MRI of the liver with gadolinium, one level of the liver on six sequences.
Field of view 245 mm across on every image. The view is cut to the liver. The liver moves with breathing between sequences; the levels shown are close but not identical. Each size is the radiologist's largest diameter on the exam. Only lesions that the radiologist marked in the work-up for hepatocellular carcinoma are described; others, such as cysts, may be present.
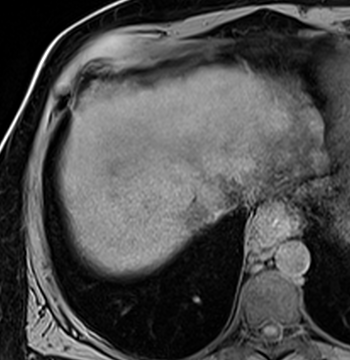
(1/6) Unenhanced T1 fat-sat.
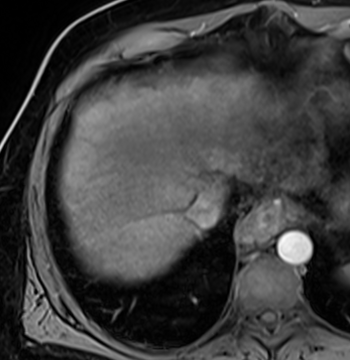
(2/6) Fat-suppressed T1, arterial phase.
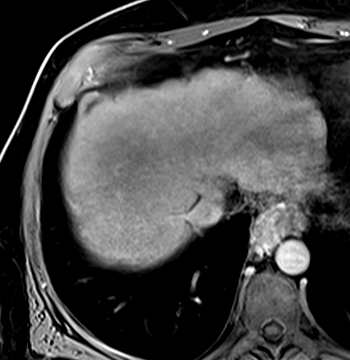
(3/6) T1 fat-sat after contrast, portal venous phase.
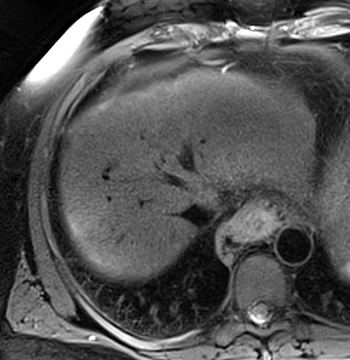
(4/6) T2 fat-sat.
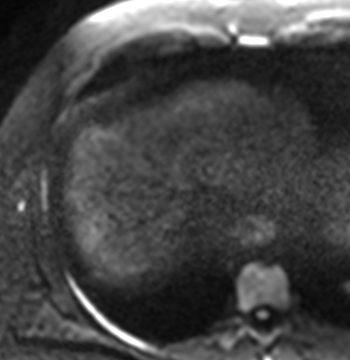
(5/6) Diffusion-weighted, high b-value (b = 800).
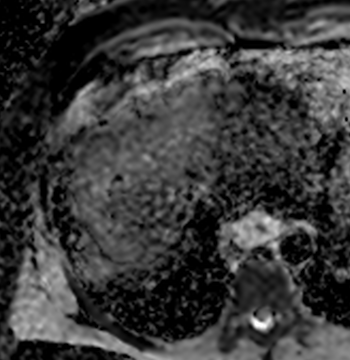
(6/6) Apparent diffusion coefficient map.
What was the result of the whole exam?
This patient had no HCC. The liver is cirrhotic.